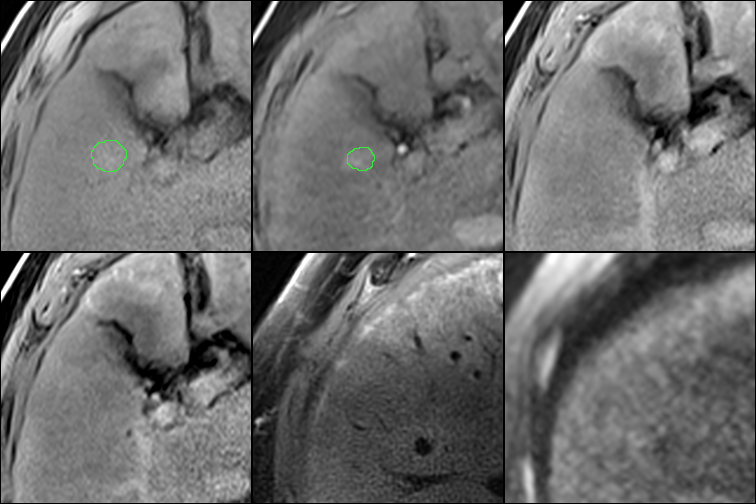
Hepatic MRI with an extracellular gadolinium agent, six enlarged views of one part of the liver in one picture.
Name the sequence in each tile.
Tiles from left to right. Upper row: pre-contrast T1; arterial phase; portal venous phase. Lower row: delayed phase; fat-suppressed T2; high-b DWI.
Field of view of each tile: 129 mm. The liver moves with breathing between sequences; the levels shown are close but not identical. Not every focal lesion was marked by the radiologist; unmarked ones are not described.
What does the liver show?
This image shows an 18 mm segment V observation. It has high signal on pre-contrast T1. It is hyperintense in the arterial phase. It cannot be told from the liver in the portal venous phase, in the delayed phase, on T2 or on high b-value diffusion.
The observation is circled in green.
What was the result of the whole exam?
Observation of 18 mm in segment V. Major LI-RADS features recorded: arterial phase hyperenhancement. LI-RADS category LR-3 (intermediate probability of malignancy). Biopsy showed well differentiated hepatocellular carcinoma.